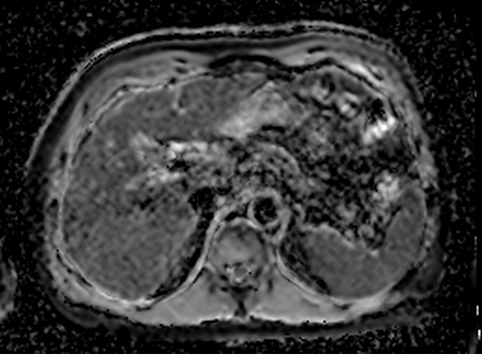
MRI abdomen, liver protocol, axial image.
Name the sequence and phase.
ADC map.
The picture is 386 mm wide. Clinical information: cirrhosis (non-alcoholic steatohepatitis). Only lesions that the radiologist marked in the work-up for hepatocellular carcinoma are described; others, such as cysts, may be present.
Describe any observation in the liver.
There is an observation of 1.0 cm in segment 3. It can be seen on the ADC map.
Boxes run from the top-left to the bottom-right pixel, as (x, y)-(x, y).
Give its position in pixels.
Position of the observation: (189, 110)-(197, 116).